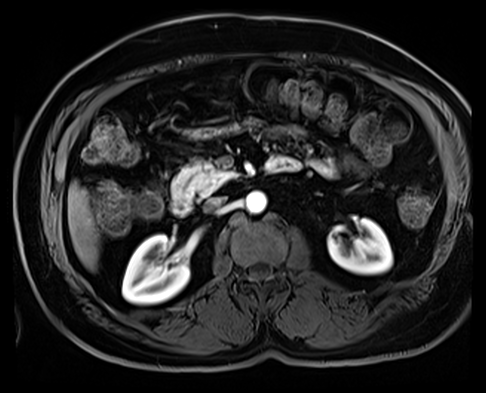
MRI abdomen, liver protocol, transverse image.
T1 fat-sat after contrast, arterial phase.
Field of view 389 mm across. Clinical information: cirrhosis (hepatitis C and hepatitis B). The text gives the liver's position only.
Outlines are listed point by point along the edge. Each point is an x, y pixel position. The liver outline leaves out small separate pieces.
Liver outline: 74,183 76,183 85,195 89,218 91,220 91,244 94,252 94,266 92,269 83,262 75,242 74,224 72,222 71,215 72,186.